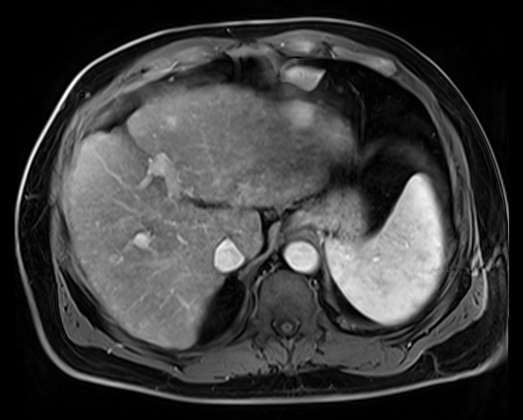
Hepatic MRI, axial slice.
Fat-suppressed T1, arterial phase.
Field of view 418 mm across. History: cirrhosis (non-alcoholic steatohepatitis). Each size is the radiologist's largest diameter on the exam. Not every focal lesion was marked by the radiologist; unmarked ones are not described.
Description: There is a lesion in segment 2. It is hyperenhancing in the arterial phase. It is cut away from its widest part here.
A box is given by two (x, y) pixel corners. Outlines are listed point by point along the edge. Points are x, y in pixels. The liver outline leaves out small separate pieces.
The outline of the lesion runs through (169, 117) (173, 118) (174, 120) (173, 128) (168, 126).
Bounding box of the liver: (70, 93)-(322, 342).